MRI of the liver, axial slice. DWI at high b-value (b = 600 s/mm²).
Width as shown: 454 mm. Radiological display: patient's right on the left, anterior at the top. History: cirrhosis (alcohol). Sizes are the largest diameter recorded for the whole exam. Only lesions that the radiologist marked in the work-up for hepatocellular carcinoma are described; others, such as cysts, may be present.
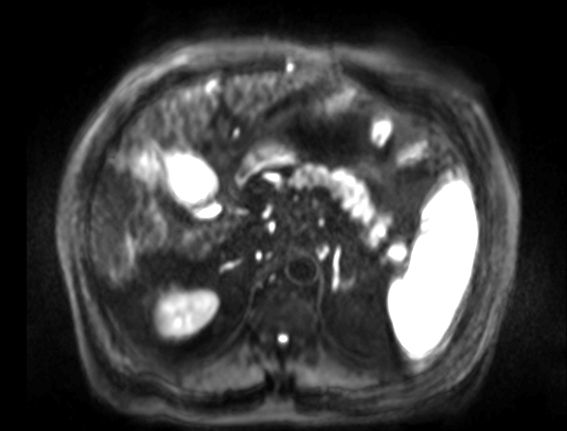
Findings: There is a 4.8 cm lesion in segment V. It is brighter than the liver on high b-value diffusion.
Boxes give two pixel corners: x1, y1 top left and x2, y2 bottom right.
Bounding box of the lesion: x1=108 y1=142 x2=158 y2=187.
Impression: Reading of the full exam: LI-RADS category LR-5 (definitely HCC). Biopsy showed well differentiated hepatocellular carcinoma.